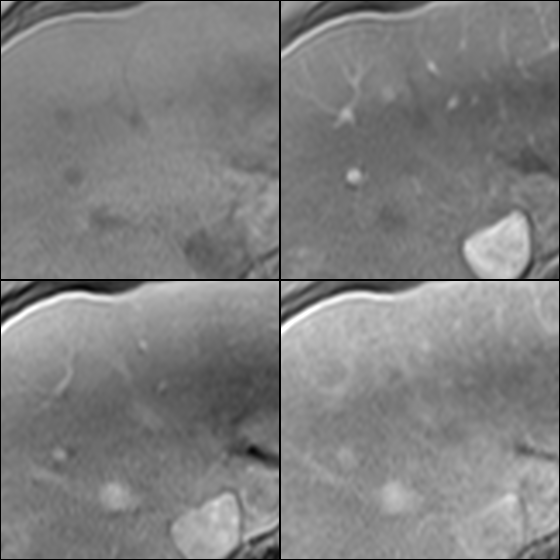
MRI abdomen, liver protocol with gadolinium, four enlarged views of one part of the liver in one picture.
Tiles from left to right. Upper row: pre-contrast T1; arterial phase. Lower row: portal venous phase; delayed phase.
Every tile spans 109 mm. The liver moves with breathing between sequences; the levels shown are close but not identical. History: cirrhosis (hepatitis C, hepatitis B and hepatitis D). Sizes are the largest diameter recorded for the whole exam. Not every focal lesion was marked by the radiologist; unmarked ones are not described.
Reading: This image shows a 12 mm segment 4 nodule. It is hyperenhancing in the arterial phase. It is partly darker than the liver in the portal venous phase (subtle washout). It shows washout in the delayed phase. It cannot be told from the liver on pre-contrast T1. The radiologist also recorded an enhancing capsule.
Conclusion: 12 mm nodule in segment 4. Major features: arterial phase hyperenhancement, washout and an enhancing capsule. LI-RADS category LR-5 (definitely HCC). Diagnosed as hepatocellular carcinoma on imaging. A further 18 mm segment 7 nodule is also in view (LR-5, HCC by imaging).